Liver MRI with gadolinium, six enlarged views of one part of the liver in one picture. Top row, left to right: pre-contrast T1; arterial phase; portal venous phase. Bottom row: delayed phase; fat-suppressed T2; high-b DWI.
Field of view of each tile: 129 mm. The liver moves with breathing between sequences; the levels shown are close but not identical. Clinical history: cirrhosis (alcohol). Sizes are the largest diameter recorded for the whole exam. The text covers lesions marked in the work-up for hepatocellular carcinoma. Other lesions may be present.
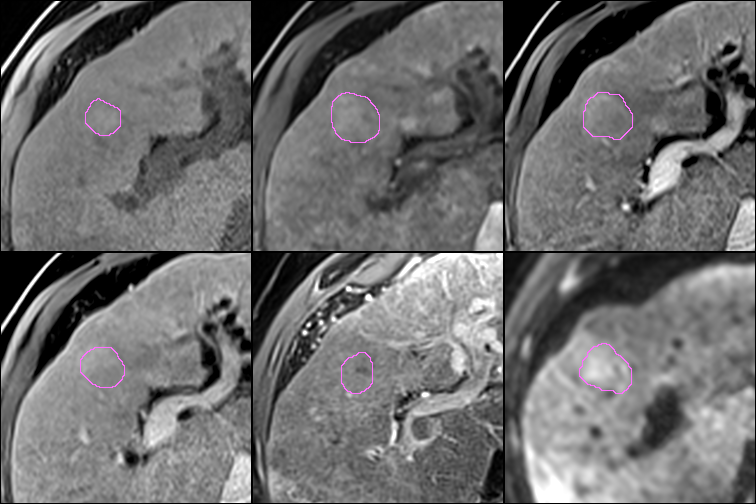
FINDINGS: A 2.8 cm lesion in segment VIII is seen. It is slightly brighter than the liver on pre-contrast T1. It is brighter than the liver in the arterial phase. It shows no washout in the portal venous phase. It shows no washout in the delayed phase. It is about isointense to the liver on T2. It has high signal on high b-value diffusion. An enhancing capsule was recorded for this lesion.
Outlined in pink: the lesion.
IMPRESSION: 2.8 cm lesion in segment VIII. Major features: arterial phase hyperenhancement and an enhancing capsule. LR-5 (definitely HCC). HCC by imaging criteria.